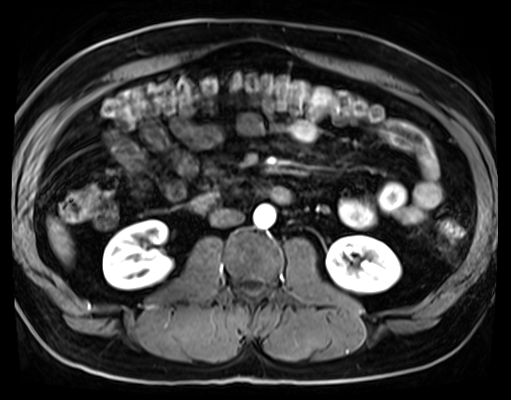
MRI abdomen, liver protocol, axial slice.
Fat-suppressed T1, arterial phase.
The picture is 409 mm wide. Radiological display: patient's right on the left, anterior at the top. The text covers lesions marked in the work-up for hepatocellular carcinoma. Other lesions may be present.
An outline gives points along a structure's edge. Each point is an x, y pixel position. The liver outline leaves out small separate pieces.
Liver outline: 49,217 57,220 65,228 73,248 72,263 67,263 62,260 56,251 48,232.